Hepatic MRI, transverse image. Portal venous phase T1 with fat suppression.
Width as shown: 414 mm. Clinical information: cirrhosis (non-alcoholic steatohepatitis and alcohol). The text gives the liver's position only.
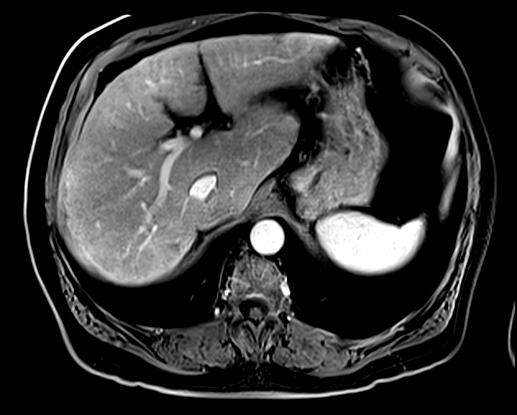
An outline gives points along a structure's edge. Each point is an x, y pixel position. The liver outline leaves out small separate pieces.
Liver outline: (274, 36) (324, 36) (332, 38) (334, 43) (322, 53) (316, 66) (306, 74) (289, 83) (268, 86) (253, 94) (250, 102) (257, 115) (278, 118) (288, 128) (291, 138) (289, 152) (252, 187) (247, 199) (240, 207) (220, 217) (212, 224) (202, 227) (198, 225) (194, 229) (188, 246) (179, 257) (157, 274) (139, 280) (125, 280) (100, 271) (92, 265) (76, 240) (71, 212) (67, 203) (67, 189) (72, 161) (79, 148) (89, 116) (107, 89) (132, 67) (145, 59) (159, 56) (171, 49) (184, 46) (200, 46) (205, 41) (212, 39) (272, 38).